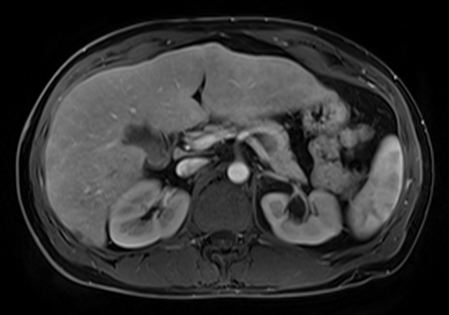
MRI abdomen, liver protocol, axial slice.
T1 fat-sat, early after contrast.
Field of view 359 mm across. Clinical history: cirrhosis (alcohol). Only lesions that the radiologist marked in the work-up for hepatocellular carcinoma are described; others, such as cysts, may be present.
No hepatocellular carcinoma was diagnosed in this patient.